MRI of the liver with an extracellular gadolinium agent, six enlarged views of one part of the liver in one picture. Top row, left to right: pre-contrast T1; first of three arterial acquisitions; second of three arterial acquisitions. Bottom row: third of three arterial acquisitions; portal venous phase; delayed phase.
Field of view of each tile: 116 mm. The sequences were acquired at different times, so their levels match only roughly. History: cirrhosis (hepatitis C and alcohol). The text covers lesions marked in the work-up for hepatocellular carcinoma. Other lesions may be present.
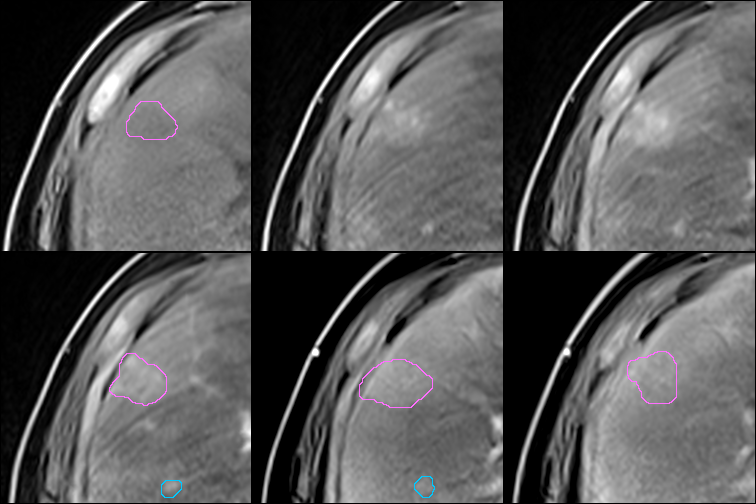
Findings: This image shows a 35 mm lesion in segment VIII. It is about isointense to the liver on pre-contrast T1. It is hyperenhancing in the arterial phase. It is brighter than the liver in the portal venous phase and shows no capsule. It is brighter than the liver in the delayed phase. Washout was recorded for this lesion but is not obvious on these views. It is cut away from its widest part on these views.
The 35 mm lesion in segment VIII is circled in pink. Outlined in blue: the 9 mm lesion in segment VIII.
Conclusion: 35 mm segment VIII lesion. Also recorded: fat in the lesion. LR-5, definitely HCC. Biopsy showed well differentiated hepatocellular carcinoma. Another marked finding is a 9 mm segment VIII lesion (LR-4, presumed dysplastic nodule).